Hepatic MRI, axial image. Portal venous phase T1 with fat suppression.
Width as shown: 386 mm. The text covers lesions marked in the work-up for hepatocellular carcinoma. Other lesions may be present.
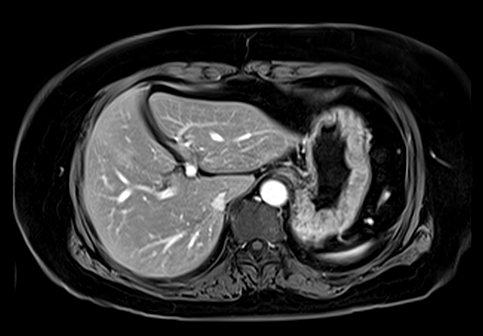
This patient had no HCC. Chronic liver disease without cirrhosis.
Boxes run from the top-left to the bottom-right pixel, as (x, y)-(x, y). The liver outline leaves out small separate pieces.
The liver lies within (84, 87)-(252, 276). Another part of it: (150, 95)-(297, 171).